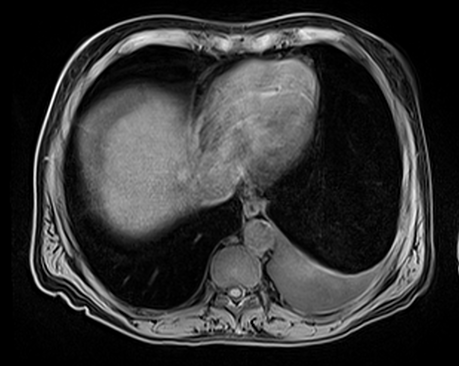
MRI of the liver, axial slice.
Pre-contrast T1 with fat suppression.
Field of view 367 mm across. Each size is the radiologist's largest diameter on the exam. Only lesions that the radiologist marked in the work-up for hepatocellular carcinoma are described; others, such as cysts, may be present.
Description: A lesion of 16 mm in segment 8 is seen. It is brighter than the liver on pre-contrast T1. This slice passes off its center.
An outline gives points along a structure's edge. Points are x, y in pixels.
The outline of the lesion runs through 183,170 188,173 185,180 181,180 178,177 179,172.